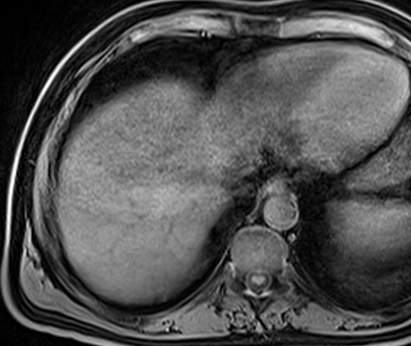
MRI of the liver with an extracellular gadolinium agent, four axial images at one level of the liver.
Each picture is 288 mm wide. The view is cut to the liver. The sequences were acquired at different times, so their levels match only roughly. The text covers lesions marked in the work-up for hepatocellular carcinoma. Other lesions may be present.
Image 1 of 4: Fat-suppressed T1 before contrast.
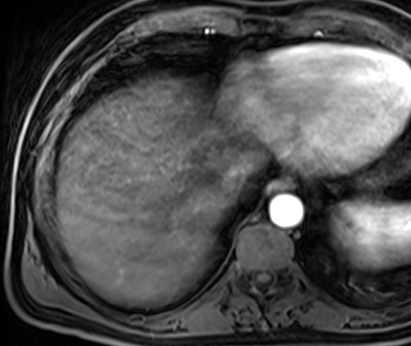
Image 2 of 4: Fat-suppressed T1, arterial phase.
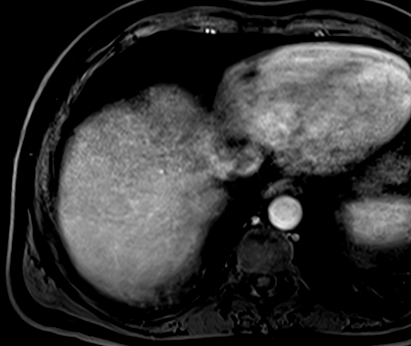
Image 3 of 4: T1 fat-sat after contrast, portal venous phase.
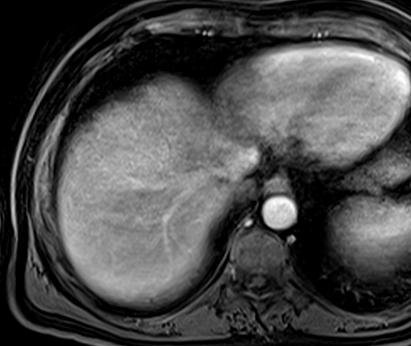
Image 4 of 4: Fat-suppressed T1, delayed phase.
Conclusion: This patient had no HCC. Background: cirrhosis.